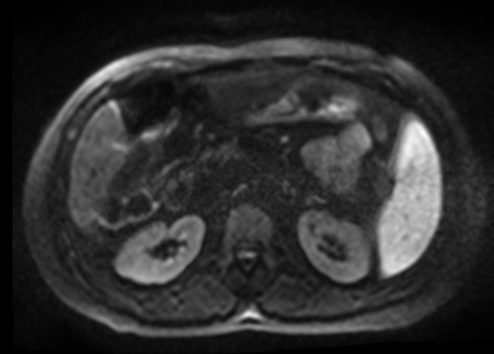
MRI of the liver, axial image.
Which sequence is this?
Diffusion-weighted, high b-value (b = 800).
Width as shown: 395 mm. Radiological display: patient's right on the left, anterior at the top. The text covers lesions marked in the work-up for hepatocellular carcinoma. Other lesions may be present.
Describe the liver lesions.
This image shows a 12 mm nodule in segment 5. It is brighter than the liver on high b-value diffusion.
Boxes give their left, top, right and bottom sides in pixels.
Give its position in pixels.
Position of the nodule: left=109, top=100, right=118, bottom=111.
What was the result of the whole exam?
On the whole exam it was read as LR-5, definitely HCC. Diagnosed as hepatocellular carcinoma on imaging.